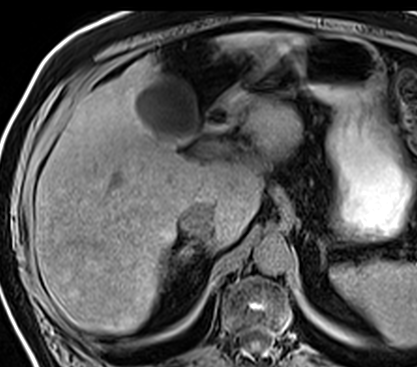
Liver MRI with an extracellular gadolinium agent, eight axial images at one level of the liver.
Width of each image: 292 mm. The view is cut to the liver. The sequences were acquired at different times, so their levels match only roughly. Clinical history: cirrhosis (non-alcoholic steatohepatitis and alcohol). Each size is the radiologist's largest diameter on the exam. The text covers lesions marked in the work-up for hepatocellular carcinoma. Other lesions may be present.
1. Unenhanced T1 fat-sat. A 1.2 cm segment III observation is visible on pre-contrast T1.
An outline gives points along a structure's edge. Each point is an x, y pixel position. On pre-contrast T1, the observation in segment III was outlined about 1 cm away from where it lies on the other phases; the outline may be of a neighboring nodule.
Outline of the observation: 279,43 283,43 287,47 285,53 279,51.
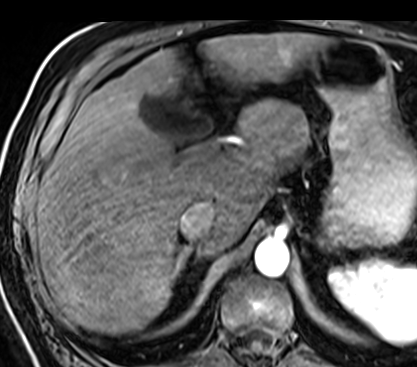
2. Arterial phase, first of three in one breath-hold.
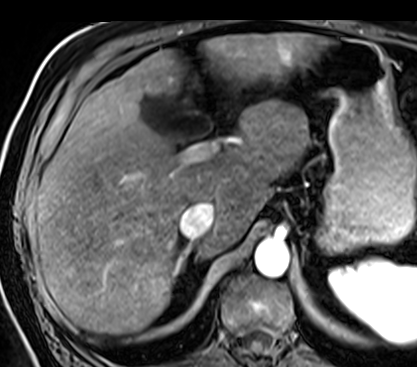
3. Arterial phase, second of three in one breath-hold.
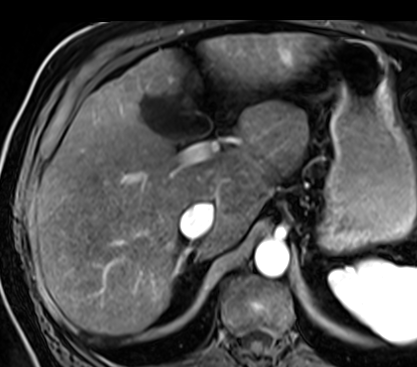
4. Arterial phase, third of three in one breath-hold. The observation is hyperenhancing in the arterial phase. Outline of the observation: 285,51 289,53 291,60 290,66 287,66 283,59 283,53.
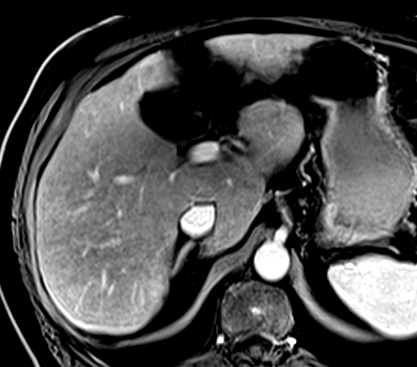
5. Portal venous phase T1 with fat suppression. The observation shows washout in the portal venous phase and shows no capsule. Outline of the observation: 283,45 287,46 287,55 285,59 281,61 281,47.
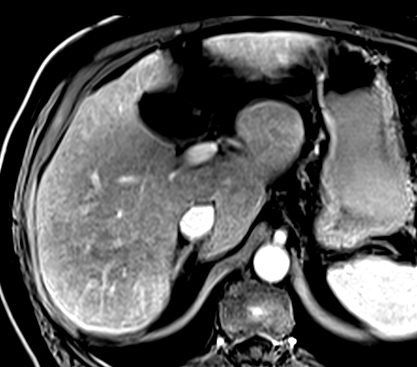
6. T1 fat-sat after contrast, delayed phase. The observation is about isointense to the liver in the delayed phase. The outline of the observation runs through 279,46 285,49 287,63 281,63 279,61 277,55 277,47.
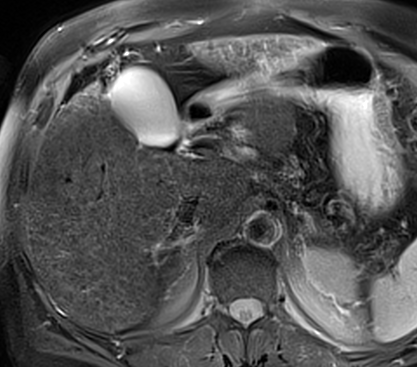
7. T2 with fat suppression. The observation is mildly hyperintense on T2. The outline of the observation runs through 256,52 263,52 265,59 263,61 256,60 254,56.
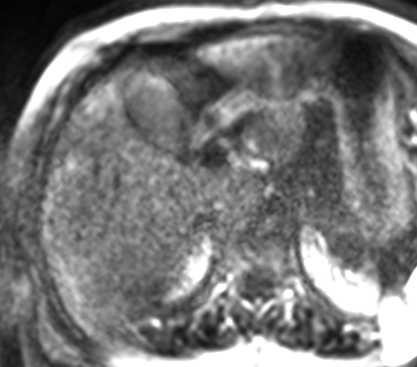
8. Diffusion-weighted, high b-value (b = 800 s/mm²). The observation is not visible on high b-value diffusion.
LI-RADS category LR-5 (definitely HCC). Diagnosed as hepatocellular carcinoma on imaging.